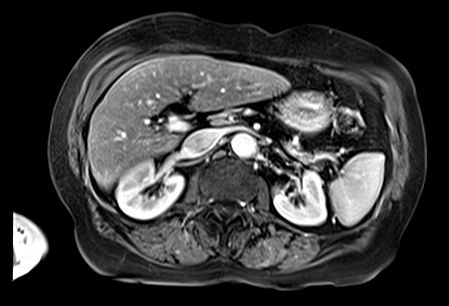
MRI abdomen, liver protocol, axial image.
Fat-suppressed T1, portal venous phase.
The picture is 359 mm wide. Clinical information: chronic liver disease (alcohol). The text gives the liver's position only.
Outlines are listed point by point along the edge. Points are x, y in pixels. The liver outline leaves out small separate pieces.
Liver outline: 172,54 184,54 190,57 207,57 212,60 224,60 228,63 257,66 261,69 279,72 287,78 288,86 282,92 270,98 258,99 256,101 245,102 231,107 218,108 216,110 189,110 184,104 182,104 172,110 165,111 160,116 160,119 164,123 169,124 171,127 182,127 187,130 181,144 177,148 177,151 174,151 167,156 146,157 132,165 120,175 113,190 98,184 90,166 89,128 92,122 93,111 101,96 108,86 126,69 159,57 170,56.